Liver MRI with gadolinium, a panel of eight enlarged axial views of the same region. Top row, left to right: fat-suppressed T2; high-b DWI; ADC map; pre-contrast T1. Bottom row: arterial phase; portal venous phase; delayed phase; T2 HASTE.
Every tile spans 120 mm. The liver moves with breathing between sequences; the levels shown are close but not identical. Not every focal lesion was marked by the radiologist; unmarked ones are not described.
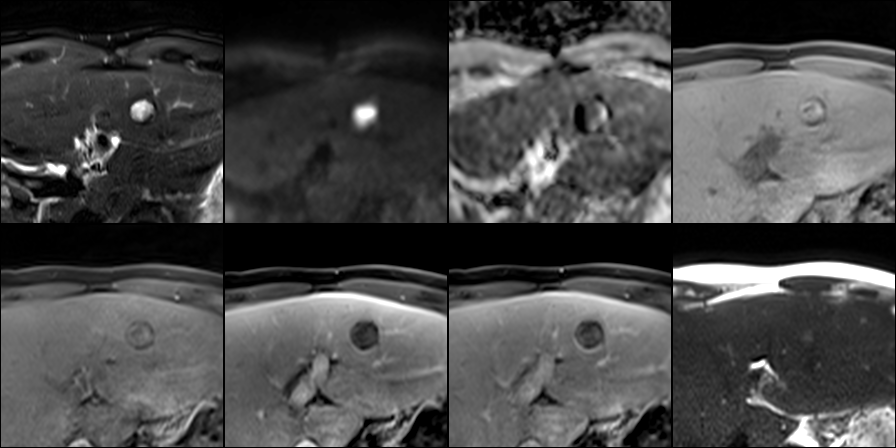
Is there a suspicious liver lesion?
A lesion of 1.8 cm in segment II is seen. It is brighter than the liver on T2. It is much brighter than the liver on high b-value diffusion. It can be seen on the ADC map. It has nearly the same signal as the liver on pre-contrast T1. It is about isointense to the liver in the arterial phase. It washes out in the portal venous phase. It shows washout in the delayed phase. An enhancing capsule was recorded for this lesion. Arterial phase hyperenhancement was recorded for this lesion but is not obvious on these views.
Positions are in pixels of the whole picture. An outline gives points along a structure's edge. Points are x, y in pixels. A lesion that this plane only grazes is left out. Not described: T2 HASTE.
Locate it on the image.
Outline of the lesion on the pre-contrast T1 tile: 808,95 819,97 827,109 827,118 817,125 808,125 799,118 799,104. On the ADC map tile, the outline of the lesion runs through 594,93 602,94 609,106 611,116 601,130 585,132 577,127 575,113 577,106 587,96.
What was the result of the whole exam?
1.8 cm lesion in segment II. Further features on the exam: blood products in the lesion and necrosis. LR-5, definitely HCC. HCC by imaging criteria.